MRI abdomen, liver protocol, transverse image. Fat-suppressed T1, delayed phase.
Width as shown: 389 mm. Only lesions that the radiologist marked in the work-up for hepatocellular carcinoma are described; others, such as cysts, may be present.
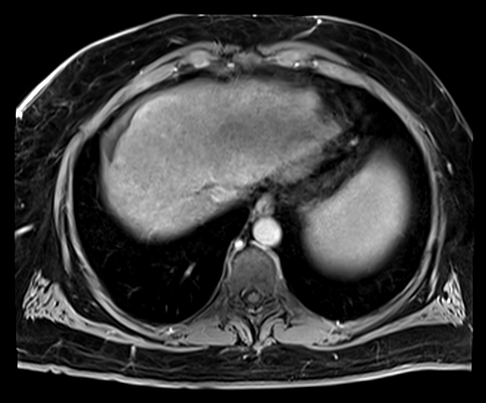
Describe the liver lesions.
No HCC was found on this exam. Known cirrhosis.